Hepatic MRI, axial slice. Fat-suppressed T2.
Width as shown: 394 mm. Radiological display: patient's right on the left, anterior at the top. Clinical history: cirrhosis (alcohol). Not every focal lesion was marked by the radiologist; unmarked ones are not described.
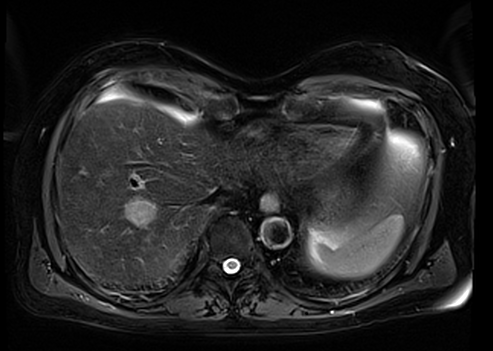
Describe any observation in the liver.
A 30 mm lesion in segment VII is seen. It is brighter than the liver on T2.
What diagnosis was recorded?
Reading of the full exam: LI-RADS category LR-5 (definitely HCC). Biopsy showed poorly differentiated hepatocellular carcinoma.